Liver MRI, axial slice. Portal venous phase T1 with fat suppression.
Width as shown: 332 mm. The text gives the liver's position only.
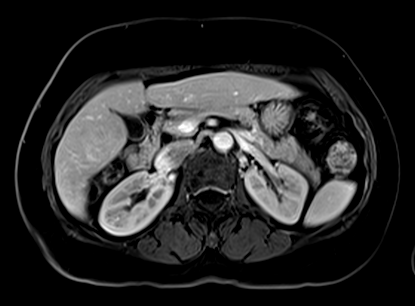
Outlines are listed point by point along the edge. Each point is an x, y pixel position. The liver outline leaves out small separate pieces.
Liver outline: 129,82 135,85 147,102 147,105 144,110 139,113 116,114 122,118 126,125 128,130 128,139 119,148 114,160 94,179 92,184 91,209 94,214 95,221 95,227 93,227 75,215 63,199 56,179 56,173 53,169 53,148 62,124 76,106 96,93 110,87 116,87. A separate part of the liver in this plane: 206,69 258,69 268,74 283,78 286,81 301,87 304,92 300,95 287,99 264,99 248,107 239,108 237,110 177,110 175,108 164,107 156,104 145,94 145,87 166,81 190,77.